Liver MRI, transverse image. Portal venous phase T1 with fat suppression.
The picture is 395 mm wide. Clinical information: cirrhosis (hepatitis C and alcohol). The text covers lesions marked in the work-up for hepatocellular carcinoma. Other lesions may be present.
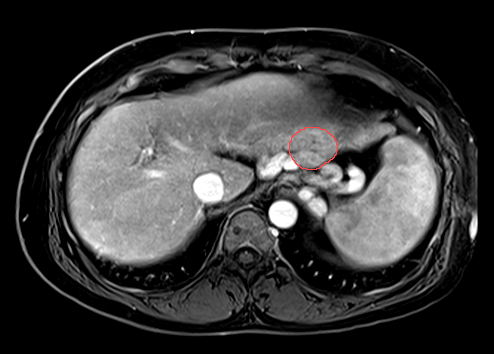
Description: 37 mm segment 2 observation. It is brighter than the liver in the portal venous phase and shows no capsule. The radiologist also recorded washout in the portal venous phase, which is hard to see on this image.
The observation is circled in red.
Conclusion: With all sequences, the radiologist's category is LI-RADS LR-5. HCC by imaging criteria.